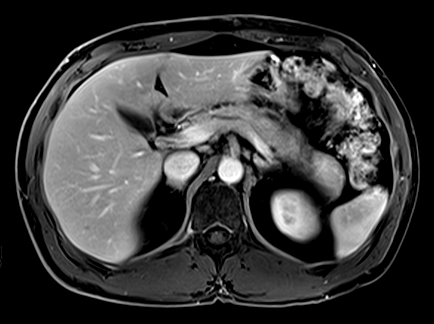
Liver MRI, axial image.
Fat-suppressed T1, portal venous phase.
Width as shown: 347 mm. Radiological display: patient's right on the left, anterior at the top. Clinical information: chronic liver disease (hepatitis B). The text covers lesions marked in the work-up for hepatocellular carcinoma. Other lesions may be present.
IMPRESSION: No hepatocellular carcinoma was diagnosed in this patient.
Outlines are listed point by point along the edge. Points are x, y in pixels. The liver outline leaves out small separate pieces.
The liver's border passes through 255,53 264,53 264,55 245,80 249,87 248,95 239,101 216,101 202,105 161,108 160,100 155,107 149,109 148,114 138,113 117,101 114,104 114,111 120,121 133,130 153,154 163,152 160,160 160,172 138,206 135,214 135,246 129,254 119,261 110,260 80,246 66,231 59,213 49,204 44,167 56,123 84,84 115,62 134,57 174,54 200,59 213,59 215,57 235,57.